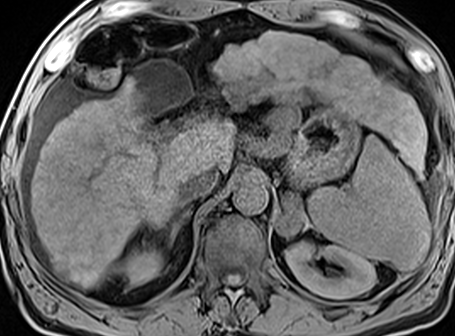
Hepatic MRI with gadolinium, one level of the liver on seven sequences.
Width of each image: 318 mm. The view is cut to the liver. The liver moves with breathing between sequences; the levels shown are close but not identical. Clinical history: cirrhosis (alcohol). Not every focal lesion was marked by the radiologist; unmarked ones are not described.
Image 1 of 7: Pre-contrast T1 with fat suppression. A lesion of 16 mm in segment 7 is slightly brighter than the liver on pre-contrast T1.
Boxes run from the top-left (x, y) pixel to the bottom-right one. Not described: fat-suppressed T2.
The lesion lies within (84, 272) to (97, 288).
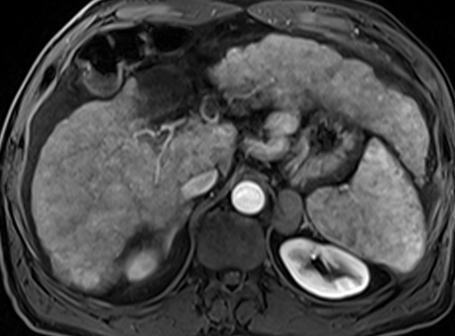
Image 2 of 7: Arterial phase T1 with fat suppression. The lesion is brighter than the liver in the arterial phase. The lesion lies within (81, 271) to (99, 290).
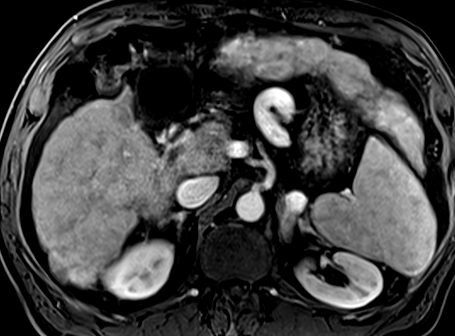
Image 3 of 7: T1 fat-sat after contrast, portal venous phase. The lesion stays brighter than the liver in the portal venous phase (no washout) and shows no capsule. Bounding box of the lesion: (77, 272) to (95, 284).
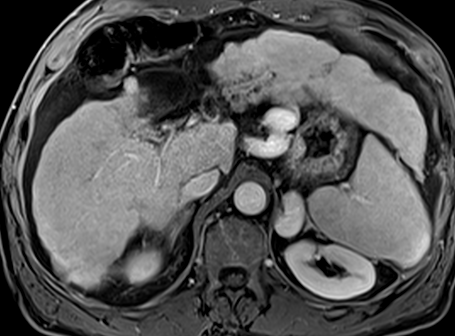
Image 4 of 7: T1 fat-sat after contrast, delayed phase. The lesion cannot be told from the liver in the delayed phase.
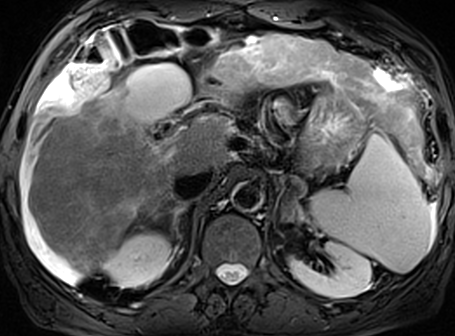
Image 5 of 7: Fat-suppressed T2.
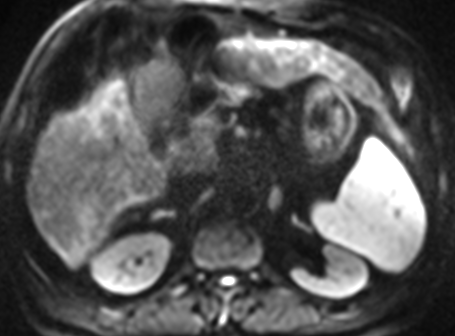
Image 6 of 7: DWI at high b-value (b = 800 s/mm²). The lesion has no correlate on high b-value diffusion.
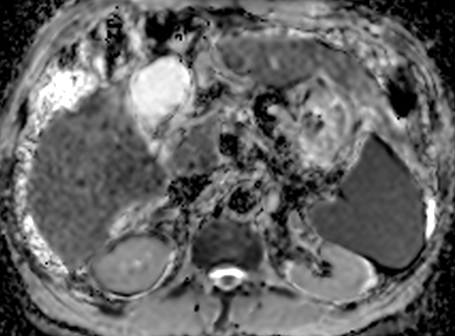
Image 7 of 7: ADC map. The lesion is not visible on the ADC map.
No restricted diffusion is seen. Major LI-RADS features recorded: arterial phase hyperenhancement. LR-3, intermediate probability of malignancy. Recorded as a presumed dysplastic nodule; not diagnosed as HCC.